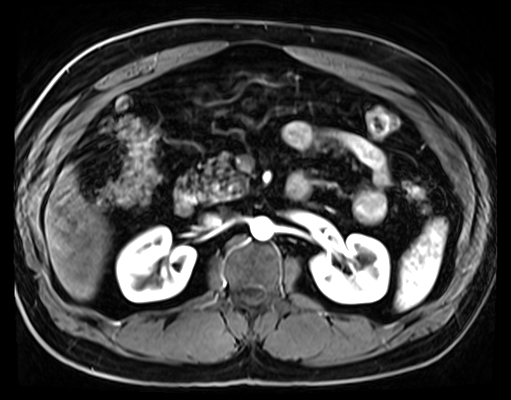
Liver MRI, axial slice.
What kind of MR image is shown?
T1 fat-sat after contrast, arterial phase.
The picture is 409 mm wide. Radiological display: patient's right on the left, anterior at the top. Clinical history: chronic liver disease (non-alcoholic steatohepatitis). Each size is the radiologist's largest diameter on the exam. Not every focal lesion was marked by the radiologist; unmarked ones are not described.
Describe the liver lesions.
No HCC was found on this exam.
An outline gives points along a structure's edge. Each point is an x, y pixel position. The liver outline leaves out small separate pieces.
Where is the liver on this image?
The liver's border passes through 69,170 75,177 79,194 95,209 106,231 105,253 96,280 95,289 91,295 83,297 74,293 61,278 48,240 48,209 63,172.